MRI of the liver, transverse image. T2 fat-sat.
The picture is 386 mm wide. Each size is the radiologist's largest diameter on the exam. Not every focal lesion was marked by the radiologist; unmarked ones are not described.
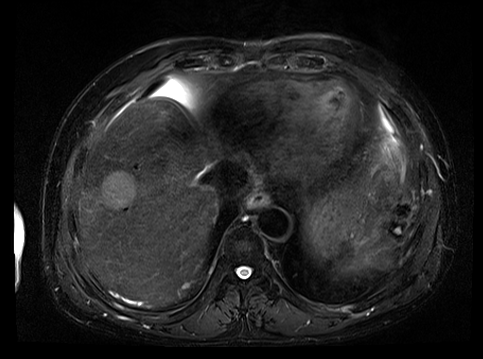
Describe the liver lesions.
This image shows a lesion of 37 mm in segment 8. It is hyperintense on T2.
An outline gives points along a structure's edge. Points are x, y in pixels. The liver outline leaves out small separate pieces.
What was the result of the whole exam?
Reading of the full exam: LI-RADS LR-5. Biopsy showed moderately differentiated hepatocellular carcinoma.
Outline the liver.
Liver outline: (150, 101) (166, 101) (177, 106) (190, 122) (219, 149) (217, 156) (201, 170) (192, 174) (189, 179) (189, 183) (192, 186) (199, 190) (210, 192) (212, 195) (212, 214) (208, 226) (205, 246) (194, 271) (192, 272) (188, 285) (176, 295) (165, 299) (143, 299) (132, 297) (117, 291) (105, 283) (93, 267) (88, 256) (82, 229) (84, 178) (90, 161) (98, 151) (109, 131) (116, 123) (128, 111) (137, 105).